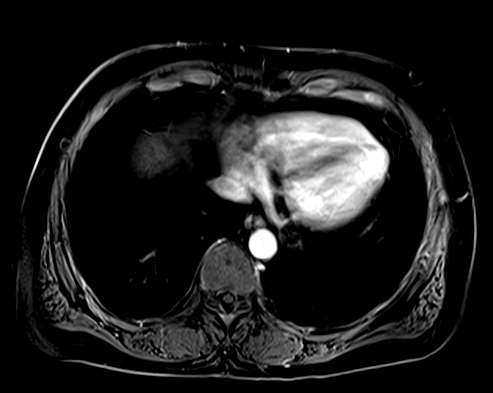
Hepatic MRI, transverse image.
Fat-suppressed T1, portal venous phase.
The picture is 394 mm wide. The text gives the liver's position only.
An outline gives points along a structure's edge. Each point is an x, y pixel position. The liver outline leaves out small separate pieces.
Liver outline: 226,99 229,99 229,107 223,116 224,126 214,138 202,140 187,149 161,170 143,171 133,163 136,146 146,135 149,133 161,132 182,119 201,113.